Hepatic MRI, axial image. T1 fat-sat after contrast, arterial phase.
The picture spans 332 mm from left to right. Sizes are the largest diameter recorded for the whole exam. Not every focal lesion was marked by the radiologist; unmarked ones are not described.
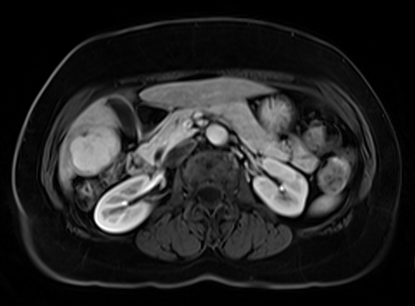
Findings: A lesion of 47 mm in segment V is seen. It shows arterial phase hyperenhancement.
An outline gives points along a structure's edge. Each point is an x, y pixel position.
Outline of the lesion: 87,125 111,127 116,131 116,134 119,138 117,154 109,164 95,174 81,174 77,171 74,168 70,154 71,135 77,129.